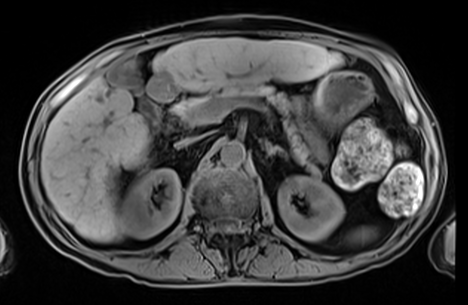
MRI abdomen, liver protocol, transverse image.
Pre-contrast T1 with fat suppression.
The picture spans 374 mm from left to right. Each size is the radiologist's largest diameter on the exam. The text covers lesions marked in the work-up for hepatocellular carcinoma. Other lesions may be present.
- Findings: 2.6 cm segment III lesion. It has low signal on pre-contrast T1.
- Impression: Reading of the full exam: LR-5 (definitely HCC). Biopsy: poorly differentiated hepatocellular carcinoma.